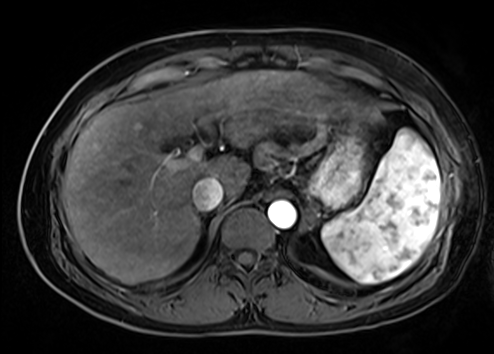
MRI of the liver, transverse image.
Arterial phase T1 with fat suppression.
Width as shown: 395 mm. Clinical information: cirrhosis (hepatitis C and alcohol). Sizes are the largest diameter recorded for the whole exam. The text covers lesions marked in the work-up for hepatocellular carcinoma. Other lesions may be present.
{"findings": "A 9 mm segment 8 observation is seen. It enhances more than the liver in the arterial phase.",
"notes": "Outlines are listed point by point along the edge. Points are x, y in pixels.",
"position": "Outline of the observation: (138, 122) (141, 124) (140, 130) (135, 129) (135, 124)."}